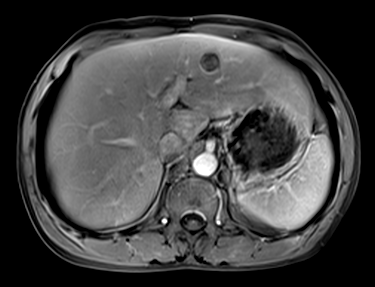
Liver MRI, axial slice.
Delayed phase T1 with fat suppression.
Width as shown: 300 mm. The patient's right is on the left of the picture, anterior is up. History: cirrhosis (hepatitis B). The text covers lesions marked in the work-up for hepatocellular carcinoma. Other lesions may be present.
{"findings": "This image shows a lesion of 18 mm in segment 2. It shows washout in the delayed phase. An enhancing capsule in the delayed phase was recorded for this lesion.", "impression": "On the whole exam it was read as LR-5, definitely HCC. Diagnosed as hepatocellular carcinoma on imaging."}